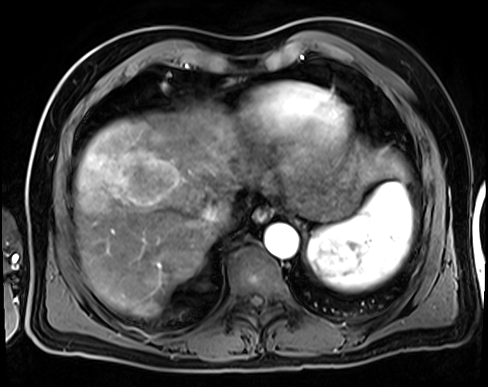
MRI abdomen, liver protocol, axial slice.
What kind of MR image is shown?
Arterial phase T1 with fat suppression.
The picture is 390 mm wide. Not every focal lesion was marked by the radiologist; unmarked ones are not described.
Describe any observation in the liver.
There is a 70 mm lesion in segment VIII. It is hyperenhancing in the arterial phase.
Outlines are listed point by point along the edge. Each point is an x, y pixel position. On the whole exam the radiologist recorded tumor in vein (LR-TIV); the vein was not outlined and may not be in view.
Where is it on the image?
The outline of the lesion runs through (128, 153) (147, 153) (155, 160) (168, 164) (177, 173) (175, 184) (163, 197) (148, 203) (129, 200) (111, 192) (101, 175) (86, 164) (91, 156) (117, 156).